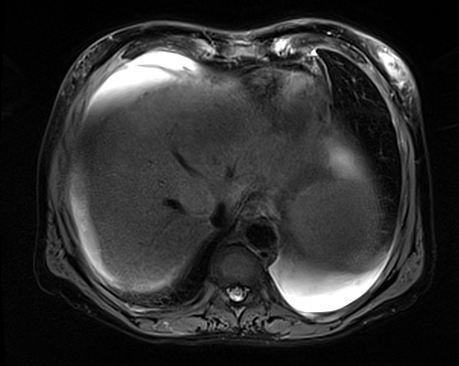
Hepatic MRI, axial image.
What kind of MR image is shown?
Fat-suppressed T2.
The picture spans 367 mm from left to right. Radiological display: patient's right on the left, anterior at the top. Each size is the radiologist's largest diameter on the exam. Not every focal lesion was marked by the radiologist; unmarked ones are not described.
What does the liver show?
28 mm segment 8 nodule. It is mildly hyperintense on T2.
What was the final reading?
With all sequences, the radiologist's category is LI-RADS LR-5. Tissue diagnosis: HCC.